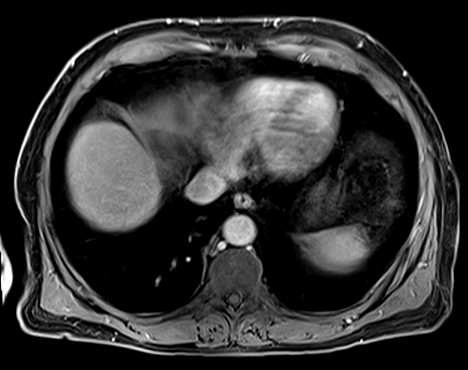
MRI abdomen, liver protocol, transverse image.
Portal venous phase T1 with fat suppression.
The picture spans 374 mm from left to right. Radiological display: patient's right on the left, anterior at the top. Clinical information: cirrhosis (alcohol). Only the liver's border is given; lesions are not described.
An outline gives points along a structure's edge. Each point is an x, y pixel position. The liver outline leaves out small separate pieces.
The outline of the liver runs through 94,123 120,124 141,145 142,149 172,148 171,160 169,162 168,173 163,185 163,193 160,202 150,215 140,223 121,230 104,229 92,224 80,214 71,197 68,177 69,151 78,133 89,124.